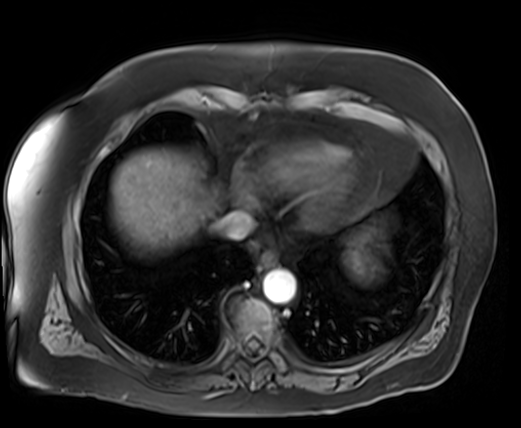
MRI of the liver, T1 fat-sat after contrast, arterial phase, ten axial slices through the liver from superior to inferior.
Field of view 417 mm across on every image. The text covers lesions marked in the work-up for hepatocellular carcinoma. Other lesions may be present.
Image 1 of 10
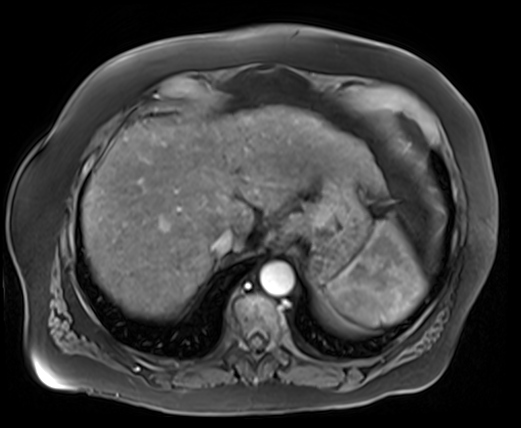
Image 2 of 10
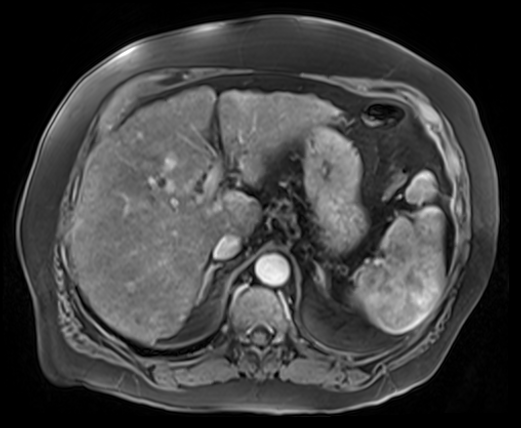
Image 3 of 10: An 11 mm segment 7 lesion shows arterial phase hyperenhancement. A 15 mm segment 4 lesion is hyperenhancing in the arterial phase.
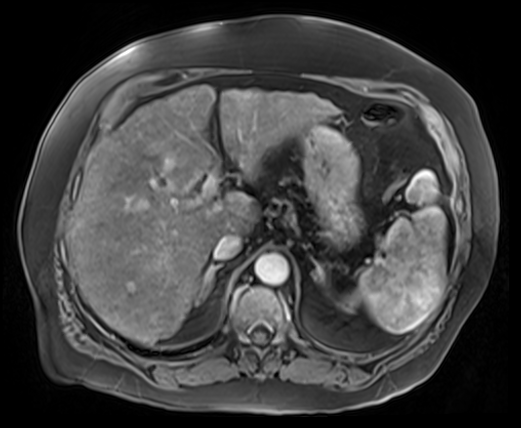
Image 4 of 10: The lesion in segment 7 is seen again. A lesion of 14 mm in segment 5 shows arterial phase hyperenhancement. The lesion in segment 4 is seen again.
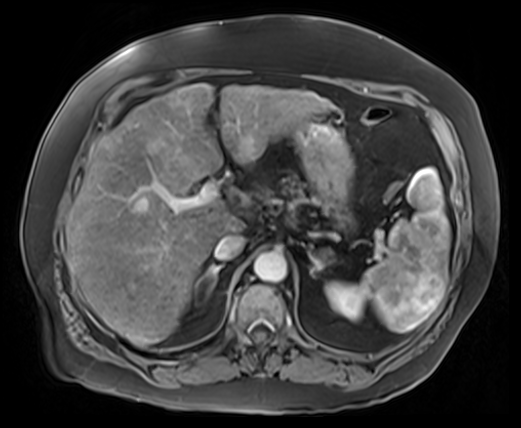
Image 5 of 10: The lesion in segment 5 is seen again. A lesion of 25 mm in segment 3 is hyperintense in the arterial phase.
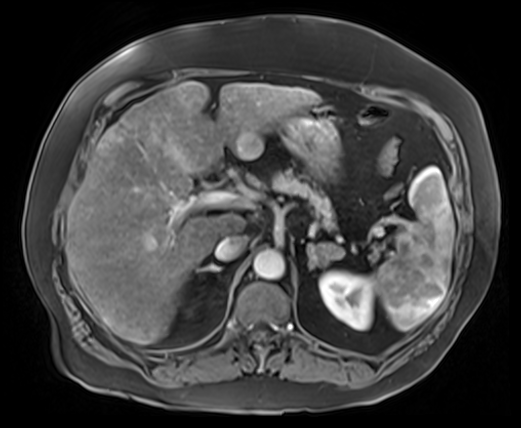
Image 6 of 10: A lesion of 17 mm in segment 6 is hyperenhancing in the arterial phase. The lesion in segment 3 is seen again.
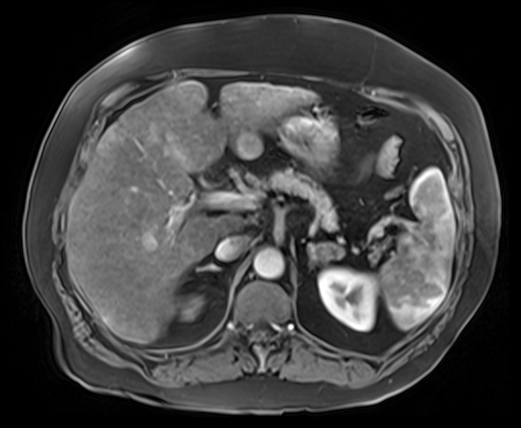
Image 7 of 10: The lesion in segment 6 is seen again. The lesion in segment 3 is seen again.
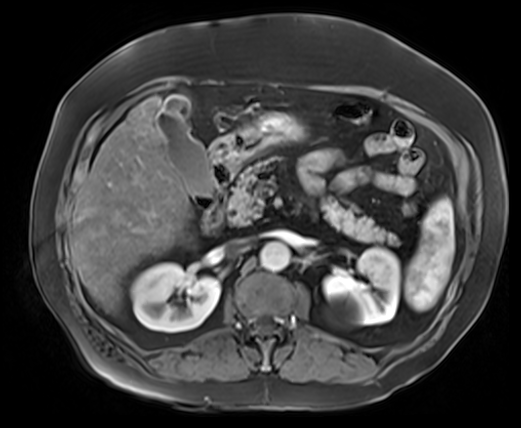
Image 8 of 10
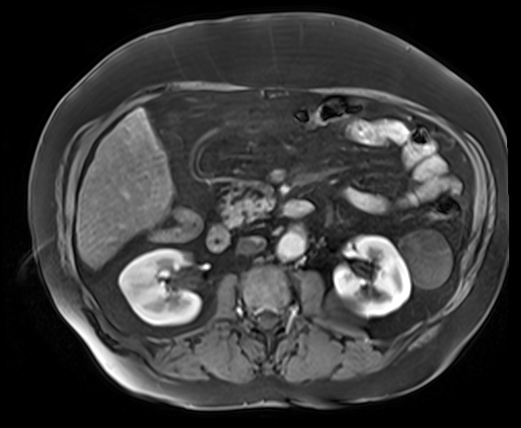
Image 9 of 10
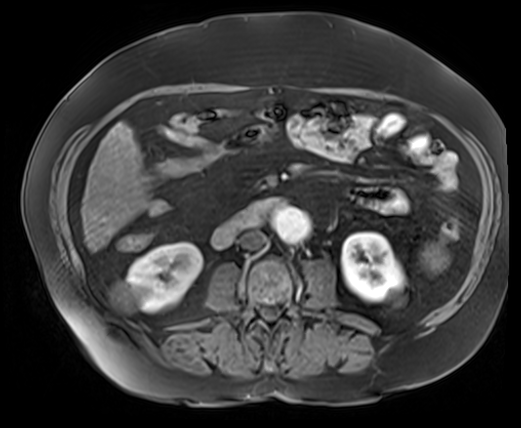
Image 10 of 10
{"impression": "Marked on the whole exam (five): lesion of 14 mm in segment 5, LR-5, HCC by imaging; 17 mm lesion in segment 6, LR-5, HCC by imaging; lesion of 15 mm in segment 4, LR-4, presumed dysplastic nodule; 25 mm lesion in segment 3, LR-5, HCC by imaging; 11 mm lesion in segment 7, LR-3, presumed dysplastic nodule. Multiple tumors, early stage by the Barcelona criteria. Background: cirrhosis. The radiologist recorded moderate cirrhotic distortion and varices as a sign of portal hypertension."}